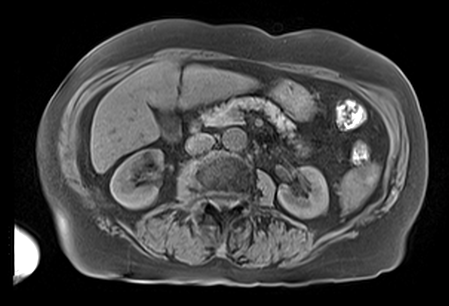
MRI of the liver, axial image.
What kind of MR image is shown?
Unenhanced T1 fat-sat.
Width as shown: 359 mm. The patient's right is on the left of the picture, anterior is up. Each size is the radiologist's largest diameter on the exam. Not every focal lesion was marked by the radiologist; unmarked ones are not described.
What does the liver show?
There is a 14 mm segment 4 nodule. It has nearly the same signal as the liver on pre-contrast T1. It is cut away from its widest part here.
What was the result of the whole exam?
Reading of the full exam: LI-RADS category LR-5 (definitely HCC). Biopsy: well differentiated hepatocellular carcinoma.